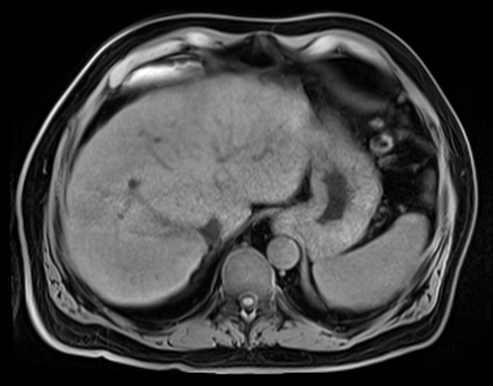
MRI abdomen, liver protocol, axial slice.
Pre-contrast T1 with fat suppression.
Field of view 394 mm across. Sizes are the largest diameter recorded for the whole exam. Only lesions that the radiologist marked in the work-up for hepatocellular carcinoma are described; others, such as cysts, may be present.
No HCC was found on this exam. Known cirrhosis.